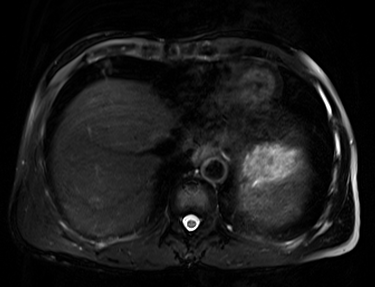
MRI abdomen, liver protocol, T2 with fat suppression, series of eight axial images through the liver, cranial to caudal.
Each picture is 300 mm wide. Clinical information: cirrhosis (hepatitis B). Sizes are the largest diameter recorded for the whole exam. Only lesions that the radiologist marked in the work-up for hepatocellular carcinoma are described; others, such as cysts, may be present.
(1/8) A nodule of 10 mm in segment VII can be seen on T2.
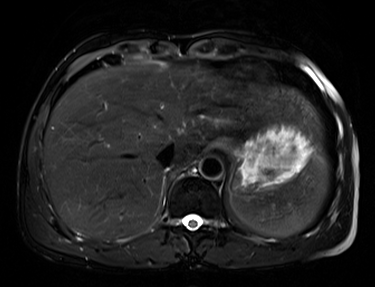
(2/8)
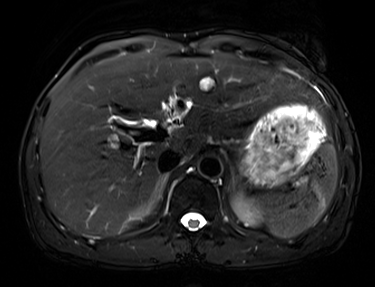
(3/8) A 14 mm nodule in segment V has high signal on T2. An 18 mm nodule in segment II is hyperintense on T2.
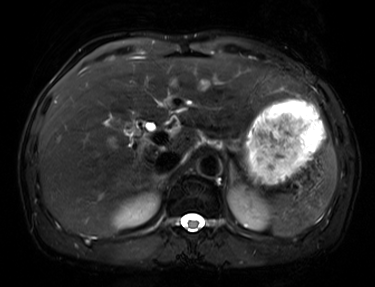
(4/8) The nodule in segment V is seen again. A nodule of 12 mm in segment II is hyperintense on T2. The 18 mm nodule in segment II is seen again.
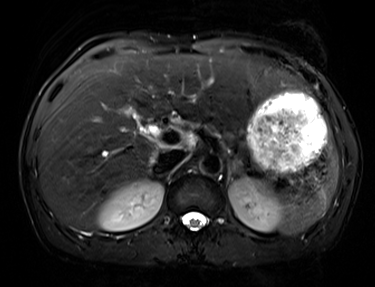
(5/8)
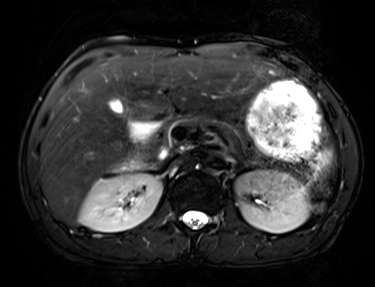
(6/8)
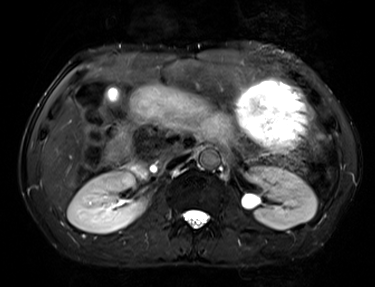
(7/8)
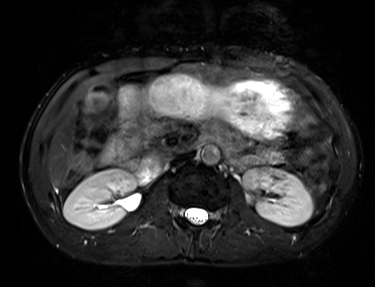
(8/8)
{"impression": "Marked on the whole exam (four): 18 mm segment II nodule, LR-5, HCC by imaging; 10 mm segment VII nodule, LR-5, HCC by imaging; 14 mm segment V nodule, LR-5, HCC by imaging; 12 mm nodule in segment II, LR-5, HCC by imaging. Recorded pattern: multiple tumors; Barcelona criteria: beyond early stage. The radiologist recorded mild cirrhotic distortion."}